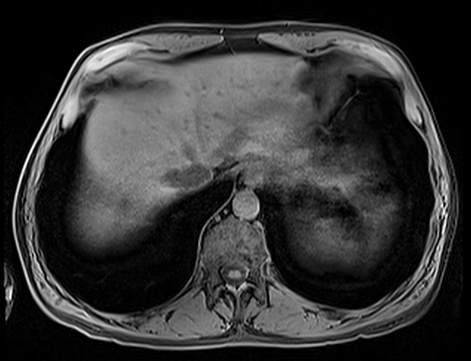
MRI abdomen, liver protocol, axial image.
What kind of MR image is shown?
Fat-suppressed T1 before contrast.
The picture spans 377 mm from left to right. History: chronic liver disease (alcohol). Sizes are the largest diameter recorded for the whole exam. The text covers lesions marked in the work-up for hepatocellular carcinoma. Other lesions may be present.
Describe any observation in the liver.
This patient had no HCC.